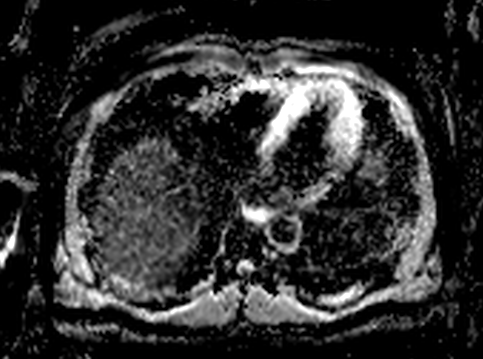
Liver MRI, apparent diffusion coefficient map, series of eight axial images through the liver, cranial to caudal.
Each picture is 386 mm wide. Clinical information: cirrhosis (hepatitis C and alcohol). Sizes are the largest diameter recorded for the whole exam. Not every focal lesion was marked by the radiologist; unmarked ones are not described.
(1/8)
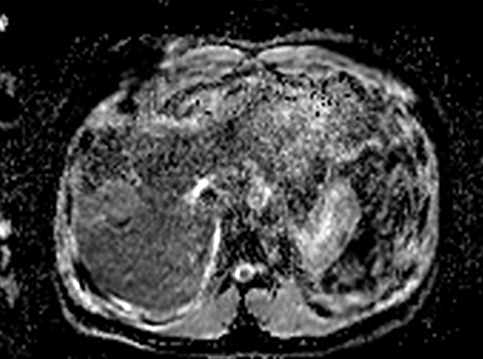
(2/8) A lesion of 37 mm in segment VIII has a higher ADC than the liver.
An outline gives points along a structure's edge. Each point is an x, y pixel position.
Outline of the 37 mm lesion in segment VIII: 114,180 129,183 133,193 138,197 138,207 123,219 118,219 106,213 99,202 100,186.
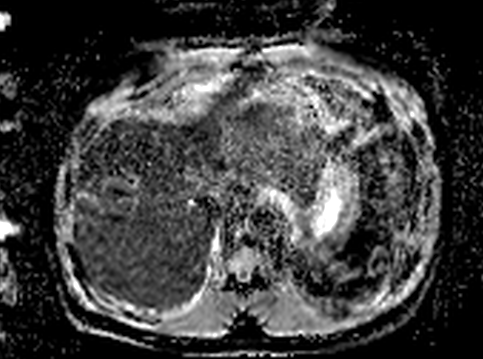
(3/8) A lesion of 21 mm in segment VIII can be seen on the ADC map. Outline of the 21 mm lesion in segment VIII: 80,197 86,197 89,200 92,200 98,206 98,215 94,219 89,219 86,216 83,216 77,210 77,200. The 37 mm lesion in segment VIII is seen again. The outline of the 37 mm lesion in segment VIII runs through 114,178 123,180 132,186 138,195 138,204 135,210 126,216 106,210 105,203 102,200 102,190 105,184.
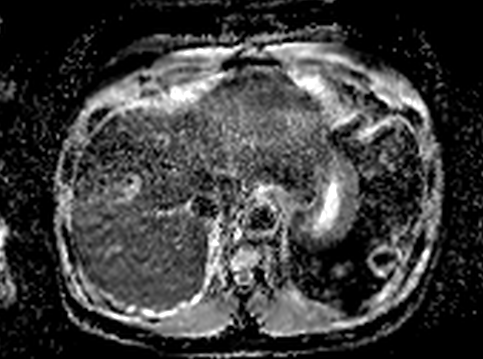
(4/8)
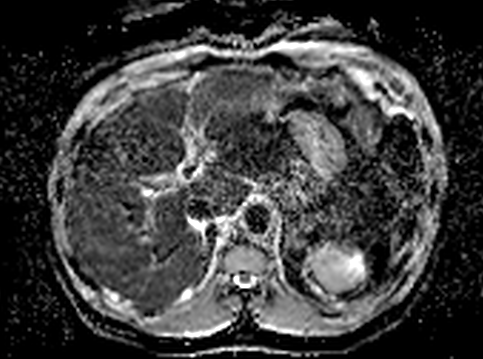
(5/8)
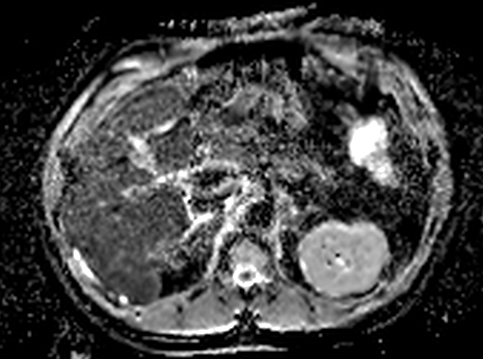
(6/8)
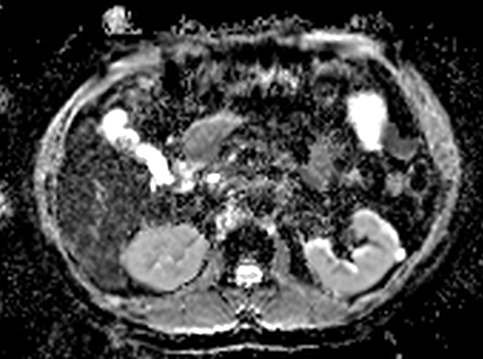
(7/8)
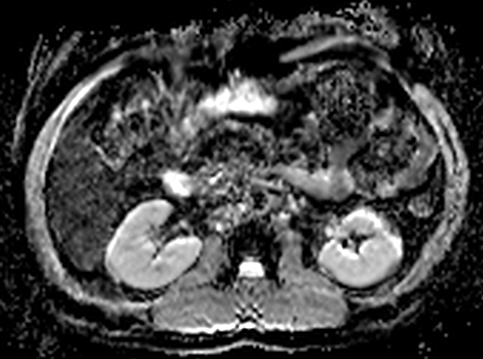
(8/8)
Marked on the whole exam (two): 21 mm lesion in segment VIII, LR-5, HCC by imaging; lesion of 37 mm in segment VIII, LR-5, biopsy-proven HCC. Recorded pattern: multiple tumors; Barcelona criteria: beyond early stage. The radiologist recorded moderate cirrhotic distortion.